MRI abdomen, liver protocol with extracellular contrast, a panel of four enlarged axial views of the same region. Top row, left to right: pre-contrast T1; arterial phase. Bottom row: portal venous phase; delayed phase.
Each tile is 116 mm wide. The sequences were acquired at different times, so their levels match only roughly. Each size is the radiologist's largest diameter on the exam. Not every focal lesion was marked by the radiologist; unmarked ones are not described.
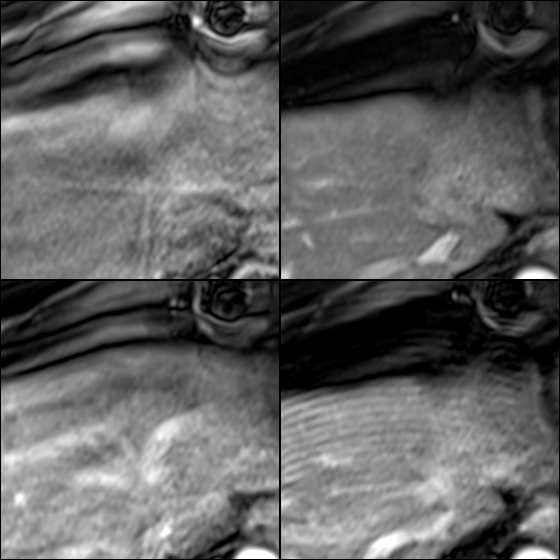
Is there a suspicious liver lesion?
An observation in segments 2 and 4 is seen. It is hyperintense on pre-contrast T1. It is hyperenhancing in the arterial phase. It shows subtle washout in the portal venous phase and has an enhancing capsule. It is brighter than the liver in the delayed phase. These views pass off its widest part.
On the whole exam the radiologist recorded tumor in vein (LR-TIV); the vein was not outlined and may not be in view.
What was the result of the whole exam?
Observation in segments 2 and 4. Tissue diagnosis: well differentiated HCC.